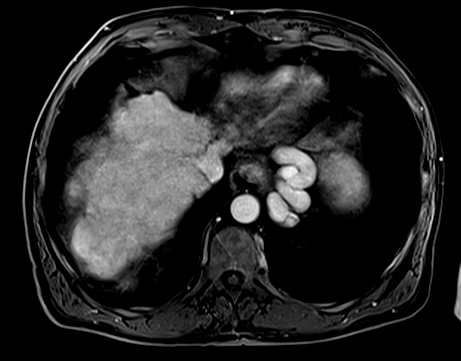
Hepatic MRI, axial image.
Portal venous phase T1 with fat suppression.
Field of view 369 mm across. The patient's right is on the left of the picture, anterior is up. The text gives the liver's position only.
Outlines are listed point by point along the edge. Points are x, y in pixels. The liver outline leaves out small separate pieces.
The liver's border passes through 157,93 160,93 172,108 180,111 184,115 206,121 223,129 220,138 212,147 198,151 192,155 193,167 201,177 208,182 208,185 198,194 195,194 178,212 169,232 164,237 144,243 131,255 119,270 108,276 101,276 86,264 78,255 77,248 72,238 75,229 86,216 87,200 80,191 80,186 90,166 101,155 102,145 110,142 117,135 117,114 139,98 142,99 147,96 154,96.